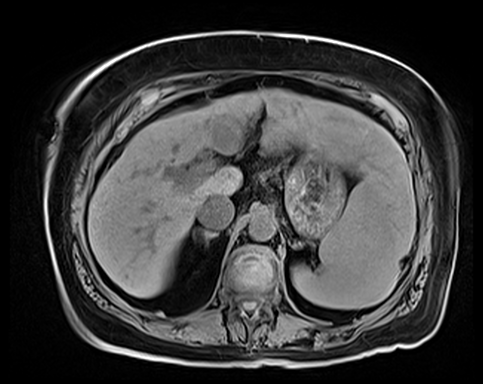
Liver MRI, axial image.
Pre-contrast T1 with fat suppression.
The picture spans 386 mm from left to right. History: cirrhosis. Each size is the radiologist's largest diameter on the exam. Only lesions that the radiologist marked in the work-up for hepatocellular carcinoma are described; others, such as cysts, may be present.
Lesion of 44 mm in segment IV. It has low signal on pre-contrast T1.
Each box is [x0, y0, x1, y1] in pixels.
Position of the lesion: [212, 114, 243, 155]. On the whole exam it was read as LR-5, definitely HCC. Diagnosed as hepatocellular carcinoma on imaging.